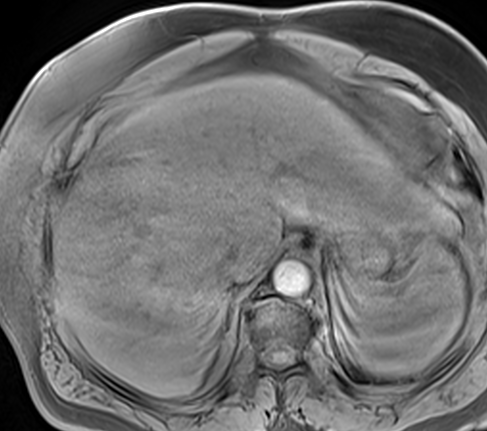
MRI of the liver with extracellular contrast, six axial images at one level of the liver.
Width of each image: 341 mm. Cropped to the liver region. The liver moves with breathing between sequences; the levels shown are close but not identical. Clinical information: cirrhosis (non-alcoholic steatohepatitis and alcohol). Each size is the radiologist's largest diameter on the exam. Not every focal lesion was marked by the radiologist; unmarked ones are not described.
(1/6) Pre-contrast T1 with fat suppression.
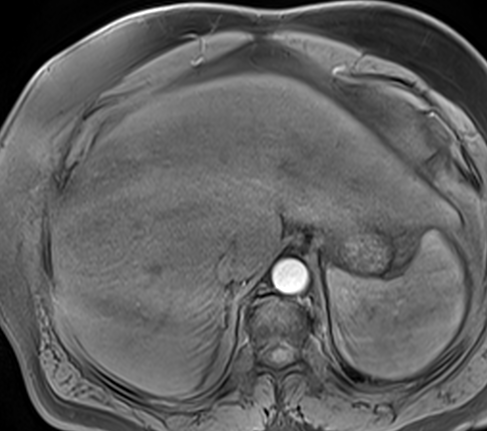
(2/6) T1 fat-sat after contrast, arterial phase.
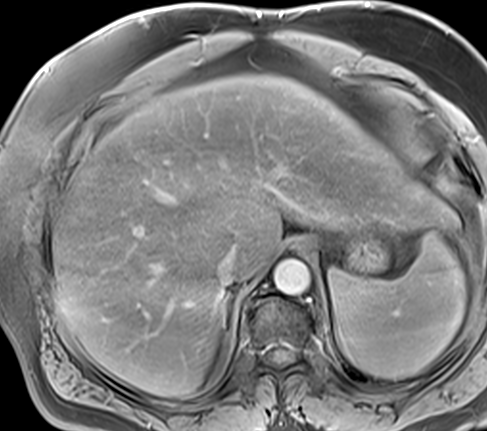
(3/6) Fat-suppressed T1, portal venous phase.
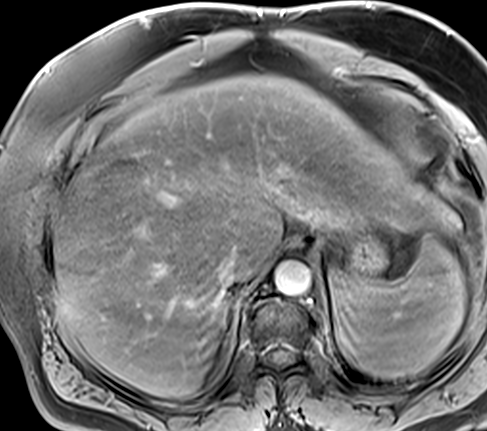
(4/6) Fat-suppressed T1, delayed phase.
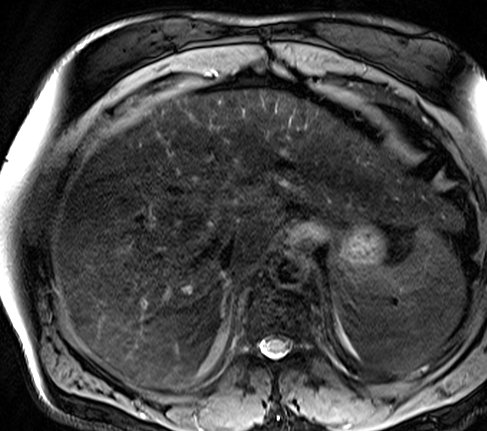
(5/6) T2 with incomplete fat suppression.
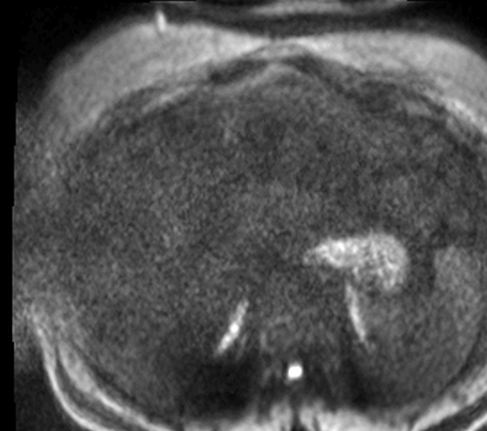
(6/6) DWI at high b-value, b600.
This patient had no HCC.